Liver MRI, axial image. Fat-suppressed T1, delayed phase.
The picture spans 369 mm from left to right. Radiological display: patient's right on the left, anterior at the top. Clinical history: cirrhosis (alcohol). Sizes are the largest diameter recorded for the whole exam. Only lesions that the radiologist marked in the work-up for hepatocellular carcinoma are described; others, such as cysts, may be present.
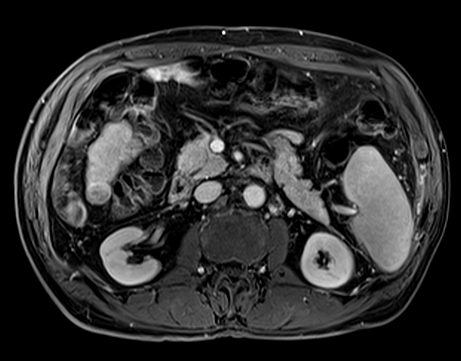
Findings: A lesion of 23 mm in segment VI is seen. It is darker than the liver in the delayed phase (washout). The radiologist also recorded an enhancing capsule in the delayed phase.
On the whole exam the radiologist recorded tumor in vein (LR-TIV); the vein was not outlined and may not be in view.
IMPRESSION: Recorded diagnosis: HCC.